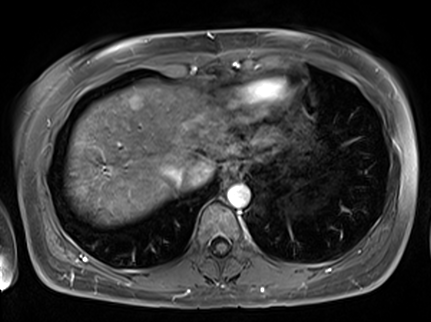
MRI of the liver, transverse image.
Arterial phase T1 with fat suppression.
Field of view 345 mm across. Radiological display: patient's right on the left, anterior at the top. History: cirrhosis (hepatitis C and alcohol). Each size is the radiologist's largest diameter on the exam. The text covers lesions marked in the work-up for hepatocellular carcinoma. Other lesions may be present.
A 12 mm segment IV nodule is seen. It is hyperenhancing in the arterial phase.